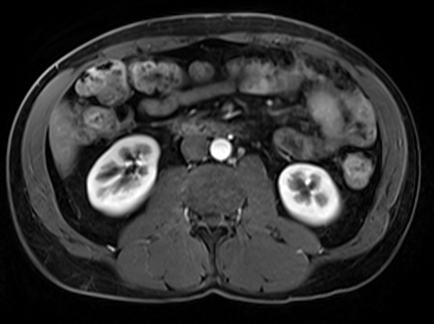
Liver MRI, transverse image.
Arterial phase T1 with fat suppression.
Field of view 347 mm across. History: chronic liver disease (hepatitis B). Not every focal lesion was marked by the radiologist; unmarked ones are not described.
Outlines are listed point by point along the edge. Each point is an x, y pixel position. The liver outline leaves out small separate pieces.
The liver's border passes through (60, 107) (66, 108) (73, 127) (71, 135) (75, 147) (75, 153) (72, 167) (67, 172) (62, 171) (56, 164) (51, 147) (54, 114).